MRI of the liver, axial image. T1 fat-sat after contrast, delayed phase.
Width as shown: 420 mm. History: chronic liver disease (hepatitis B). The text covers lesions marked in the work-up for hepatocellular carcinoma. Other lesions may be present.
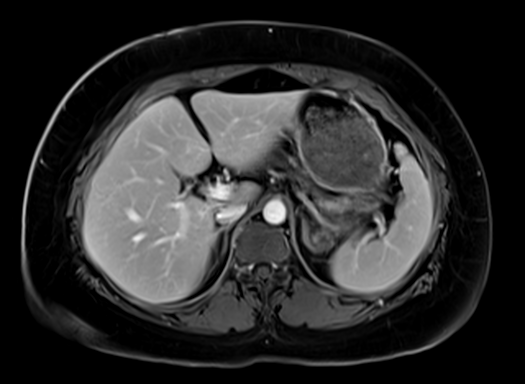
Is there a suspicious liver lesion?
This image shows a 14 mm nodule in segment 5. It does not wash out in the delayed phase and shows no capsule. This slice passes off its center.
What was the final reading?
Reading of the full exam: LR-2 (probably benign). Recorded as a hemangioma.